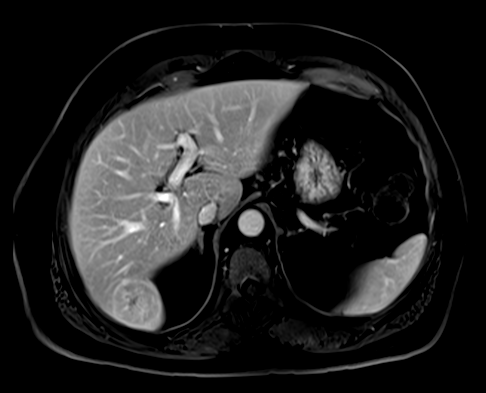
MRI of the liver, axial slice.
Delayed phase T1 with fat suppression.
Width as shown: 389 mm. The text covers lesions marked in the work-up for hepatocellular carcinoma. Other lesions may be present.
There is an observation of 5.0 cm in segments 6 and 7. It shows no washout in the delayed phase and has an enhancing capsule.
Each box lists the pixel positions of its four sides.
The observation lies within left=112, top=282, right=162, bottom=327. Reading of the full exam: LI-RADS category LR-5 (definitely HCC). Diagnosed as hepatocellular carcinoma on imaging.